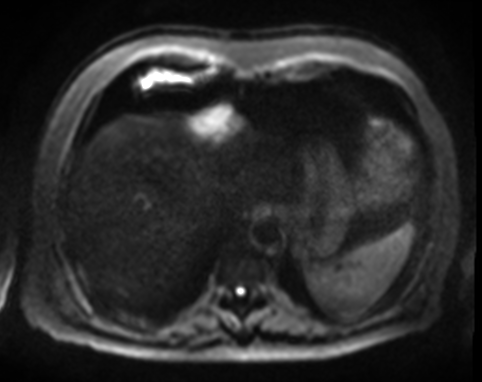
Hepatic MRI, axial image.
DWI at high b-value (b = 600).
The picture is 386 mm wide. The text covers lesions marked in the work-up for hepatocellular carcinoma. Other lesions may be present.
There is a 62 mm mass in segments 2 and 3. It is much brighter than the liver on high b-value diffusion. This slice passes off its center. Reading of the full exam: LI-RADS LR-5. Diagnosed as hepatocellular carcinoma on imaging.